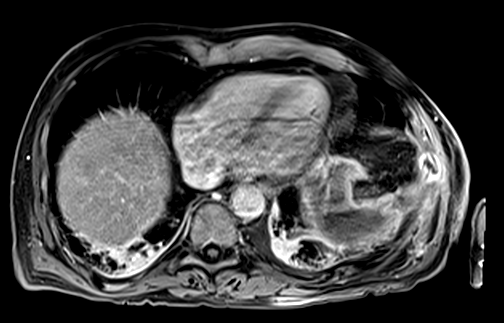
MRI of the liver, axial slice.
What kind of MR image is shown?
Fat-suppressed T1, delayed phase.
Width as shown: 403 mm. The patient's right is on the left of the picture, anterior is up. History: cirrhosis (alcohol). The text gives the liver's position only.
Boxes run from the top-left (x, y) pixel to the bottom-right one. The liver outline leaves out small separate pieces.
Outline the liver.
The liver lies within (57, 111) to (169, 249).